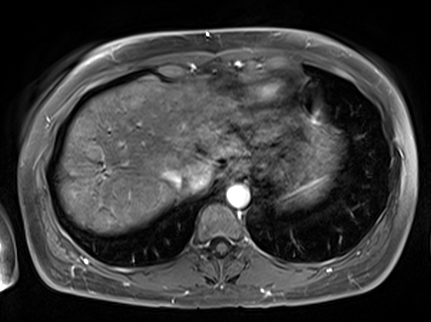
Liver MRI, axial image.
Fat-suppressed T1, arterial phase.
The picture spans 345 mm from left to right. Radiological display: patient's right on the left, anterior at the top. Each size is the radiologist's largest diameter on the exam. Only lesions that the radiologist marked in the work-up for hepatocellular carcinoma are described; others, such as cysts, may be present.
There is a 12 mm lesion in segment IV. It is hyperintense in the arterial phase. It is cut away from its widest part here.
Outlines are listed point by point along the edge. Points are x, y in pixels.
The outline of the lesion runs through 136,97 141,102 141,106 134,108 132,106 132,100.